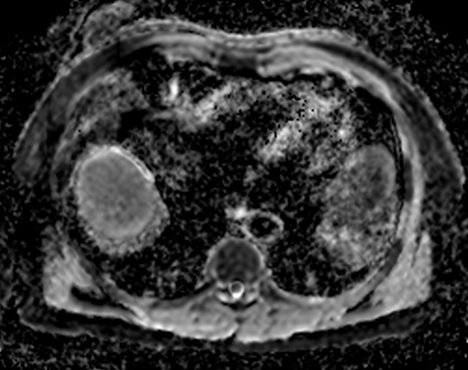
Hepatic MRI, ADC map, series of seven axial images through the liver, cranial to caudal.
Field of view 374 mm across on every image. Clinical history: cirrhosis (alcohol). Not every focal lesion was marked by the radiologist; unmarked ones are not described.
Image 1 of 7
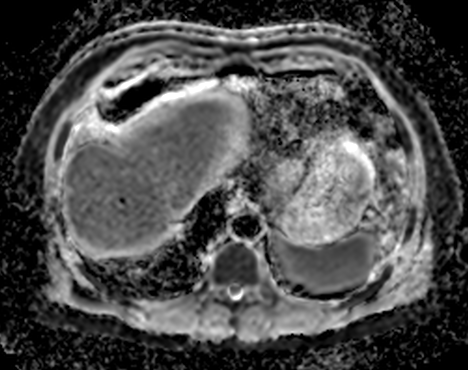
Image 2 of 7
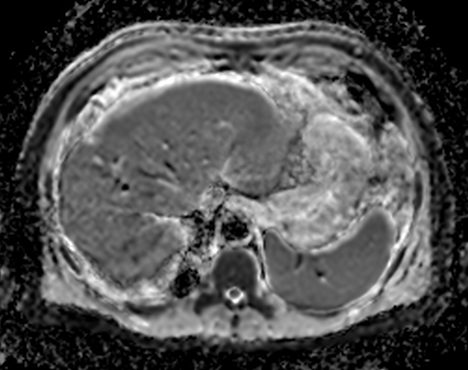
Image 3 of 7
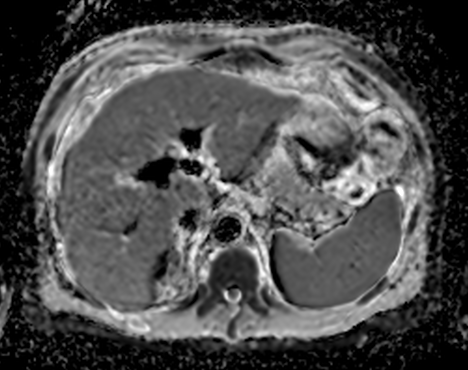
Image 4 of 7
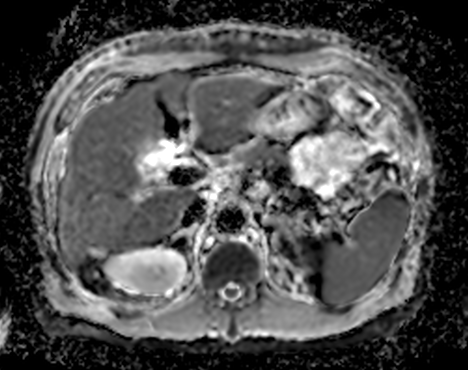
Image 5 of 7: A 16 mm lesion in segment 3 is visible on the ADC map.
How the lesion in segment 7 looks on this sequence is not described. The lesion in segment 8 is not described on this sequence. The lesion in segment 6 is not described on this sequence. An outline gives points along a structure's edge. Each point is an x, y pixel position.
The outline of the lesion in segment 3 runs through 204,113 213,113 218,116 218,130 215,133 208,133 206,131 204,125.
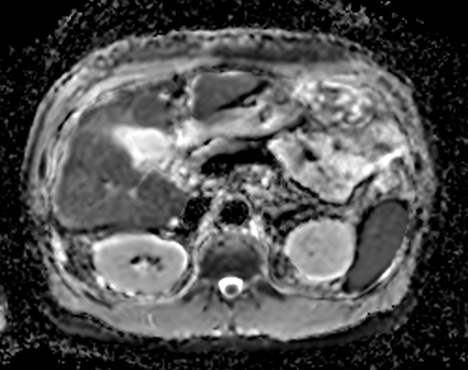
Image 6 of 7
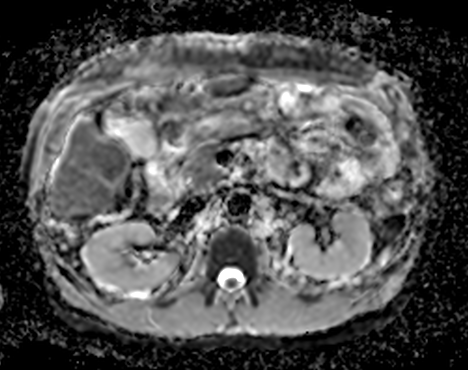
Image 7 of 7
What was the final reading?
Marked on the whole exam (four): lesion of 16 mm in segment 3, LR-4, biopsy-proven HCC; 15 mm lesion in segment 7, LR-2, hemangioma; 12 mm segment 8 lesion, LR-2, hemangioma; 10 mm segment 6 lesion, LR-2, hemangioma. Single tumor, very early stage by the Barcelona criteria. The radiologist recorded moderate cirrhotic distortion.